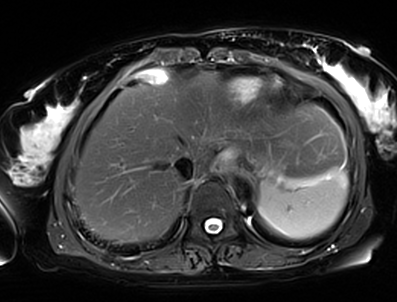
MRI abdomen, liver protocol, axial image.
T2 fat-sat.
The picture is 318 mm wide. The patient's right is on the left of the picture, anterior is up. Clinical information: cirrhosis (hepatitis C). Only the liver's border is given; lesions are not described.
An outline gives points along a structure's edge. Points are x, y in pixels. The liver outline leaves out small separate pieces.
The liver's border passes through 196,75 211,75 215,77 224,88 227,101 236,115 279,116 299,112 306,107 313,107 317,109 337,132 341,148 340,162 338,164 332,164 329,167 310,175 291,175 289,173 282,172 271,161 252,150 238,146 225,147 223,149 210,147 210,156 195,174 192,158 181,155 172,162 172,167 186,182 184,184 180,209 165,229 156,235 145,239 118,239 94,228 88,222 83,211 82,202 79,196 79,180 89,140 100,122 123,93 130,89 135,89 137,87 162,89 174,84 180,84.